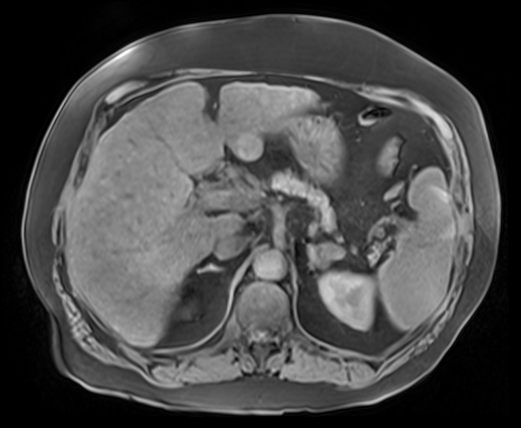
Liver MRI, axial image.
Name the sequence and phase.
Unenhanced T1 fat-sat.
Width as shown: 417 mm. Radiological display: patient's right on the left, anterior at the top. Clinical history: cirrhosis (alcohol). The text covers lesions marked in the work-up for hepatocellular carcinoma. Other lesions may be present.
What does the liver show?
25 mm segment 3 lesion. It is hyperintense on pre-contrast T1.
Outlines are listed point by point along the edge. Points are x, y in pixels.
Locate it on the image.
Outline of the lesion: (246, 133) (251, 133) (262, 141) (262, 153) (256, 160) (253, 161) (242, 159) (236, 151) (236, 144) (238, 139).